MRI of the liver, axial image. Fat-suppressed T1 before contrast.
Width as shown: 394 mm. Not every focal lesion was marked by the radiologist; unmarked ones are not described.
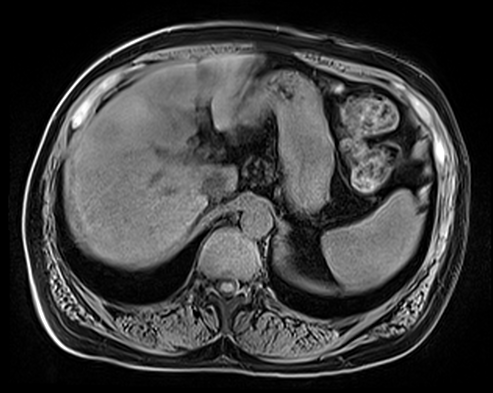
Reading: A 35 mm mass in segment VIII is seen. It has nearly the same signal as the liver on pre-contrast T1. This slice passes off its center.